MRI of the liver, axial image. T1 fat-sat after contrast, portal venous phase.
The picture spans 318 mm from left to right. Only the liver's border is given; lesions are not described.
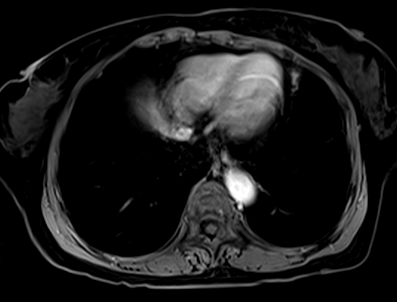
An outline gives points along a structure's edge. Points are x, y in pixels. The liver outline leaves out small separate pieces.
Liver outline: 144,86 152,86 156,89 168,102 168,105 174,113 171,121 157,131 152,131 146,128 133,115 133,95.